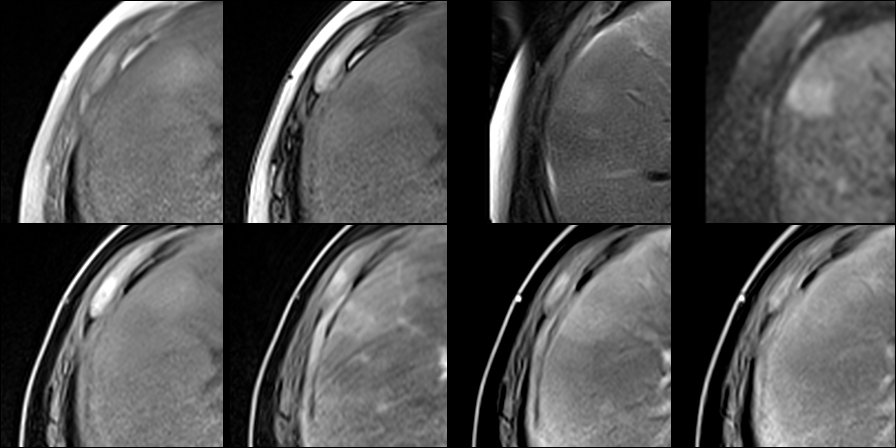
MRI of the liver with extracellular contrast, a panel of eight enlarged axial views of the same region.
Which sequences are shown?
Tiles from left to right. Upper row: in-phase T1; opposed-phase T1; fat-suppressed T2; high-b DWI. Lower row: pre-contrast T1; arterial phase; portal venous phase; delayed phase.
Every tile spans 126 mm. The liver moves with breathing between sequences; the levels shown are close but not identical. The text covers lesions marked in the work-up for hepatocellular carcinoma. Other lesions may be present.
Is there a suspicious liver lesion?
A 35 mm segment 8 lesion is seen. It is slightly brighter than the liver on T2. It has high signal on high b-value diffusion. It is about isointense to the liver on pre-contrast T1. It enhances more than the liver in the arterial phase. It is brighter than the liver in the portal venous phase and shows no capsule. It is brighter than the liver in the delayed phase. Washout was recorded for this lesion but is not obvious on these views.
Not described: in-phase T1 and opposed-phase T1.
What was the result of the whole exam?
35 mm segment 8 lesion. Major LI-RADS features recorded: arterial phase hyperenhancement and washout. Further features on the exam: fat in the lesion. LI-RADS category LR-5 (definitely HCC). Tissue diagnosis: well differentiated HCC. A further 9 mm segment 8 lesion is also in view (LR-4, presumed dysplastic nodule).